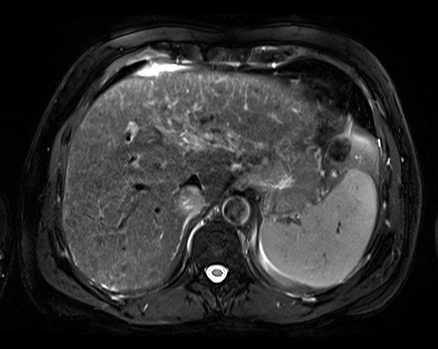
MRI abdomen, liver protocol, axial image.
Fat-suppressed T2.
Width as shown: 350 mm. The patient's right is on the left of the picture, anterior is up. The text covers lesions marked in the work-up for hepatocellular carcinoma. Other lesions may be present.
This image shows a 32 mm segment VII observation. It is brighter than the liver on T2.
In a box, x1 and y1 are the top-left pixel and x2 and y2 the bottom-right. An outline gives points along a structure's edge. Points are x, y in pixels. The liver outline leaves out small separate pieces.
Bounding box of the observation: x1=174 y1=186 x2=205 y2=218. With all sequences, the radiologist's category is LI-RADS LR-5. Biopsy showed moderately differentiated hepatocellular carcinoma.
The outline of the liver runs through 178,75 221,75 274,82 296,92 309,104 313,112 313,124 306,133 287,134 280,138 268,151 254,156 232,174 217,195 206,203 206,206 199,214 187,215 184,223 179,229 175,250 160,275 154,281 135,284 115,284 103,281 81,267 71,251 64,223 64,192 69,176 69,166 73,145 84,124 100,103 124,83 133,80 164,79.